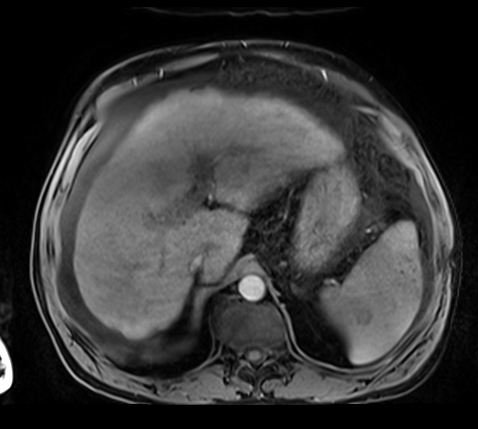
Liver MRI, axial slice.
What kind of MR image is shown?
Fat-suppressed T1, arterial phase.
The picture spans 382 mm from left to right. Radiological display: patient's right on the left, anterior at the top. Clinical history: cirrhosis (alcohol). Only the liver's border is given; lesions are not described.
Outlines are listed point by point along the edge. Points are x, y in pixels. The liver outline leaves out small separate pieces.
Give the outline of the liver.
The liver's border passes through 191,97 208,97 226,101 279,106 319,129 339,146 340,151 336,156 329,159 304,160 282,167 254,202 243,205 221,201 217,191 216,169 209,162 199,162 195,168 194,183 186,201 186,208 190,213 199,216 211,213 230,213 242,218 242,227 231,256 216,277 208,278 204,273 204,265 209,255 209,248 196,248 185,260 183,269 189,281 169,317 164,322 143,332 131,333 102,317 82,292 77,261 81,225 90,197 123,144 144,116 161,105.